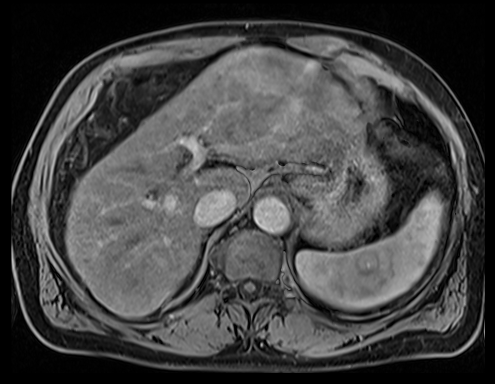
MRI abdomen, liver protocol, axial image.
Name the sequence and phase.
Fat-suppressed T1, arterial phase.
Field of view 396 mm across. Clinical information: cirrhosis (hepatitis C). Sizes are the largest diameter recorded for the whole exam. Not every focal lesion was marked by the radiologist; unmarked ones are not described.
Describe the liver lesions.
A nodule of 21 mm in segment 6 is seen. It shows arterial phase hyperenhancement.
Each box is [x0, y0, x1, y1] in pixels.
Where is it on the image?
Bounding box of the nodule: [165, 188, 184, 213].
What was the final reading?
On the whole exam it was read as LI-RADS category LR-5 (definitely HCC). Biopsy showed well differentiated hepatocellular carcinoma.